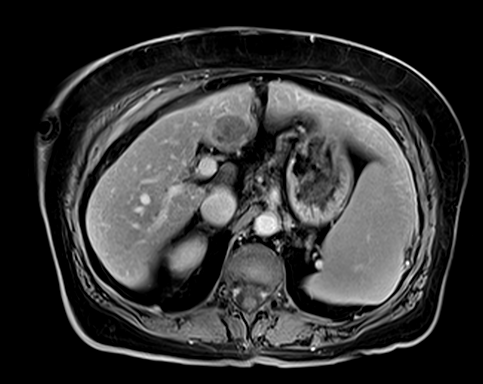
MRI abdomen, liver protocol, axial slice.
Delayed phase T1 with fat suppression.
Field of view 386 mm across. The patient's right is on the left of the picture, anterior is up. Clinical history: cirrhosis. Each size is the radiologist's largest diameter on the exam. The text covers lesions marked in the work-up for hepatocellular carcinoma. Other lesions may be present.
Findings: A lesion of 44 mm in segment 4 is seen. It shows washout in the delayed phase. The radiologist also recorded an enhancing capsule in the delayed phase.
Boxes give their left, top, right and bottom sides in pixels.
Position of the lesion: left=212, top=114, right=257, bottom=150.
IMPRESSION: Reading of the full exam: LI-RADS category LR-5 (definitely HCC). HCC by imaging criteria.